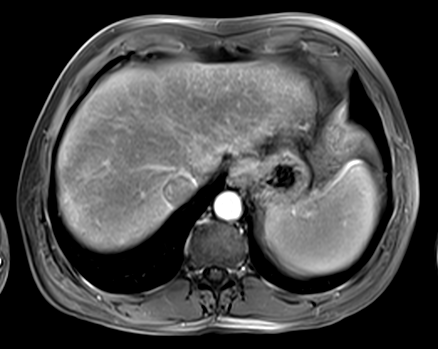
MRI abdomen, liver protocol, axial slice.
Fat-suppressed T1, delayed phase.
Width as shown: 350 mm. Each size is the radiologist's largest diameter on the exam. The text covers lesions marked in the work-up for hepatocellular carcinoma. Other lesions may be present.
Description: This image shows a 3.2 cm segment 7 lesion. It shows washout in the delayed phase and has an enhancing capsule.
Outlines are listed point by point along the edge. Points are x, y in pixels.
The outline of the lesion runs through 171,175 189,175 197,185 197,190 194,195 175,208 170,207 163,199 163,183.
IMPRESSION: With all sequences, the radiologist's category is LI-RADS category LR-5 (definitely HCC). Tissue diagnosis: moderately differentiated HCC.